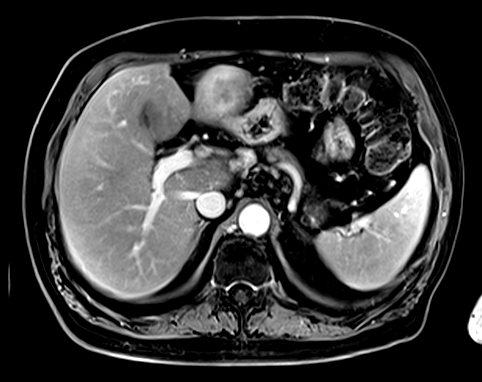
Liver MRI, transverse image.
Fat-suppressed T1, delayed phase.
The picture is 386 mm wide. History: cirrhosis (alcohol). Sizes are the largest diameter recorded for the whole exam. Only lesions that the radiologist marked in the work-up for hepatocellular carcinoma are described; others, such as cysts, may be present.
There is a lesion of 62 mm in segments II and III. It is brighter than the liver in the delayed phase. This slice passes off its center. The radiologist also recorded an enhancing capsule in the delayed phase. Washout in the delayed phase was recorded for this lesion but is not obvious on this image.
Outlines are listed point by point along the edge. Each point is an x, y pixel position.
The outline of the lesion runs through (218, 71) (231, 71) (248, 79) (249, 92) (246, 99) (246, 106) (241, 112) (235, 115) (228, 117) (212, 115) (202, 105) (200, 87) (204, 80) (213, 72).